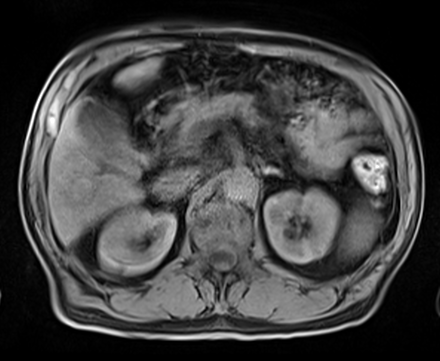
MRI abdomen, liver protocol, transverse image.
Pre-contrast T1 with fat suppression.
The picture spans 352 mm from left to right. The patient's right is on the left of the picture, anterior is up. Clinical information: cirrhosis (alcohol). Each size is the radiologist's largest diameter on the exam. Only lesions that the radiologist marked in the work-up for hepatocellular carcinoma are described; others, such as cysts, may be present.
Lesion of 30 mm in segment 5. It has nearly the same signal as the liver on pre-contrast T1. With all sequences, the radiologist's category is LR-5, definitely HCC. Diagnosed as hepatocellular carcinoma on imaging.